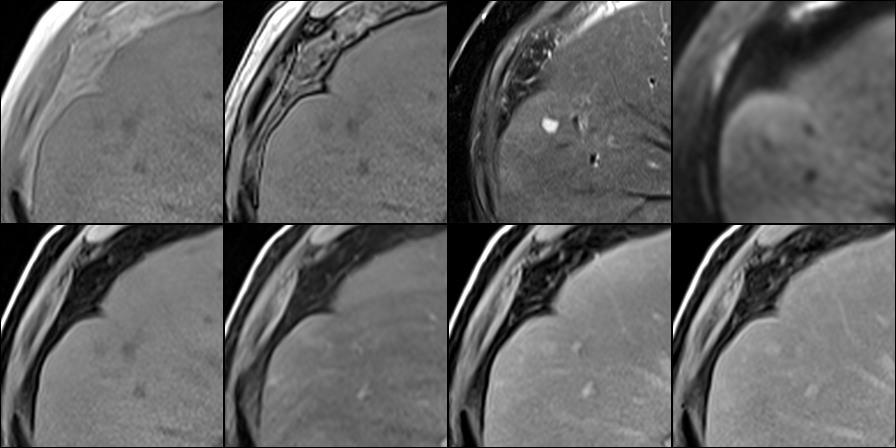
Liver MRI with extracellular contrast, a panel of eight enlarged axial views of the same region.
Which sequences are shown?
Top row, left to right: in-phase T1; opposed-phase T1; fat-suppressed T2; high-b DWI. Bottom row: pre-contrast T1; arterial phase; portal venous phase; delayed phase.
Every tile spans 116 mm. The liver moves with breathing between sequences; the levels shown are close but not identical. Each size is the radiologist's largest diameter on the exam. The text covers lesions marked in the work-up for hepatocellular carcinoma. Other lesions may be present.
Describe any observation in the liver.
This image shows a 12 mm segment 8 lesion. It is brighter than the liver on T2. It has low signal on pre-contrast T1. It has nearly the same signal as the liver in the arterial phase. It shows no washout in the portal venous phase and has no enhancing capsule. It does not wash out in the delayed phase. It cannot be told from the liver on high b-value diffusion.
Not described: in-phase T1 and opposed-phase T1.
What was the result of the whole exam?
Lesion of 12 mm in segment 8. LI-RADS LR-2. Recorded as a hemangioma.